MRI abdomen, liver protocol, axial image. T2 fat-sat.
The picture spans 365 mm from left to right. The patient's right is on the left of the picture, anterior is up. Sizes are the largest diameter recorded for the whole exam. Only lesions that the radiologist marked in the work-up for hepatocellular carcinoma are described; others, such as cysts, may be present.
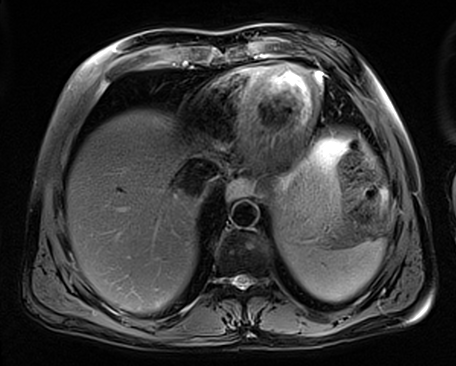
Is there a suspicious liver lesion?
No HCC was found on this exam. No cirrhosis was recorded.